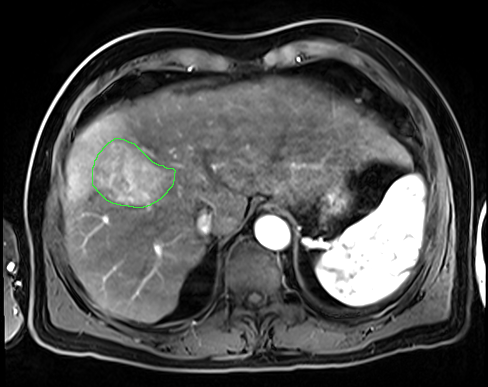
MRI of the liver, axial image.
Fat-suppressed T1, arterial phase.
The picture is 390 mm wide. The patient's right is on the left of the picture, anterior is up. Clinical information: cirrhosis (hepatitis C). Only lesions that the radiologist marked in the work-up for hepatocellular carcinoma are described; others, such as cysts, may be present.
There is a 70 mm segment 8 lesion. It shows arterial phase hyperenhancement.
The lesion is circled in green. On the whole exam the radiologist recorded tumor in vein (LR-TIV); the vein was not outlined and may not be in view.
Recorded as hepatocellular carcinoma.